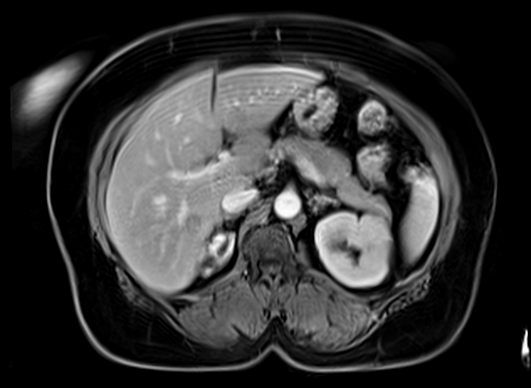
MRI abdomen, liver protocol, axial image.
Fat-suppressed T1, delayed phase.
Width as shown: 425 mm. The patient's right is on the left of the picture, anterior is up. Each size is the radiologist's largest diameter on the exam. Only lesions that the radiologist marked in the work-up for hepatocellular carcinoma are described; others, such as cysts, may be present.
Findings: There is a mass of 3.0 cm in segment 7. It shows washout in the delayed phase. This slice passes off its center.